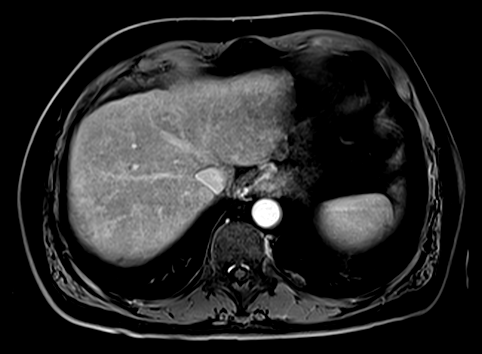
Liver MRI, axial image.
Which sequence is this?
Delayed phase T1 with fat suppression.
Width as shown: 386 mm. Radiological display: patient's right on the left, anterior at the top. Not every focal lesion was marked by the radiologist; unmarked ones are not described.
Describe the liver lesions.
A 12 mm nodule in segment 4 is seen. It shows subtle washout in the delayed phase and is bordered by an enhancing capsule.
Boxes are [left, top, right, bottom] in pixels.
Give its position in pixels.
The nodule lies within [169, 113, 178, 122].
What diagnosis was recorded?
With all sequences, the radiologist's category is LR-5 (definitely HCC). Diagnosed as hepatocellular carcinoma on imaging.